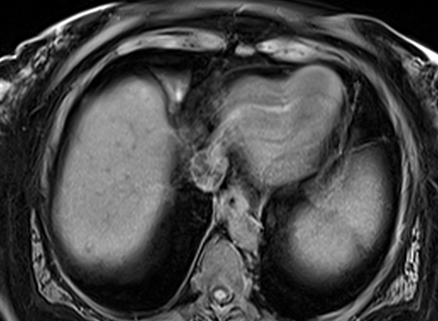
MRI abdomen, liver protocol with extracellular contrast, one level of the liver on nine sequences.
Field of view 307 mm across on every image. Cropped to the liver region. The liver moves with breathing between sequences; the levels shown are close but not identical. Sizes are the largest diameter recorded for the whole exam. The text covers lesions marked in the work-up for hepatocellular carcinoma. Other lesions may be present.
Image 1: Pre-contrast T1 with fat suppression. A lesion of 12 mm in segment VII is darker than the liver on pre-contrast T1.
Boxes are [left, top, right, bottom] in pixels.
Position of the lesion: [86, 240, 93, 254].
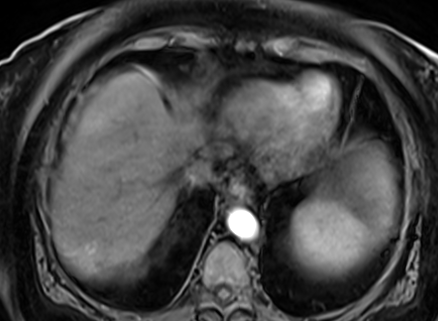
Image 2: Arterial phase, first of three in one breath-hold.
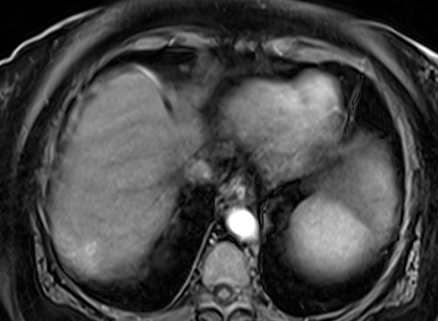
Image 3: Second of three arterial acquisitions.
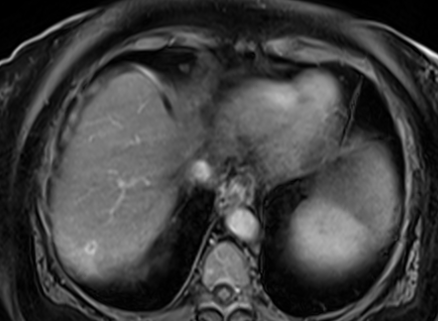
Image 4: Arterial phase, third of three in one breath-hold. The lesion enhances more than the liver in the arterial phase. Bounding box of the lesion: [85, 242, 96, 254].
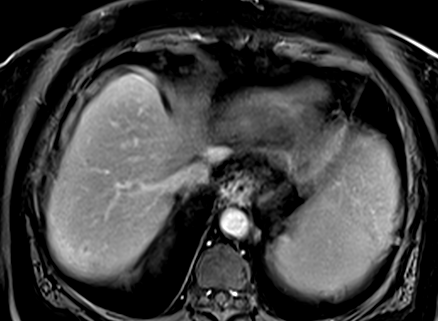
Image 5: T1 fat-sat after contrast, portal venous phase. The lesion does not wash out in the portal venous phase and has an enhancing capsule. Bounding box of the lesion: [81, 241, 90, 257].
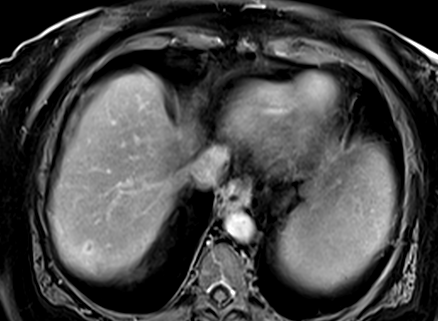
Image 6: Fat-suppressed T1, delayed phase. The lesion stays brighter than the liver in the delayed phase (no washout) and is bordered by an enhancing capsule. Bounding box of the lesion: [84, 240, 93, 254].
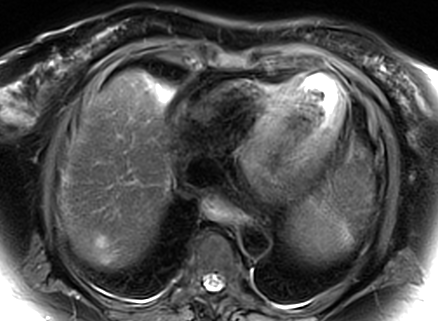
Image 7: T2 with fat suppression. The lesion is brighter than the liver on T2. The lesion lies within [97, 237, 106, 248].
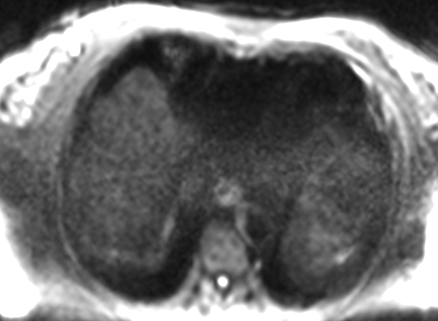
Image 8: DWI at high b-value (b = 800 s/mm²). The lesion cannot be told from the liver on high b-value diffusion.
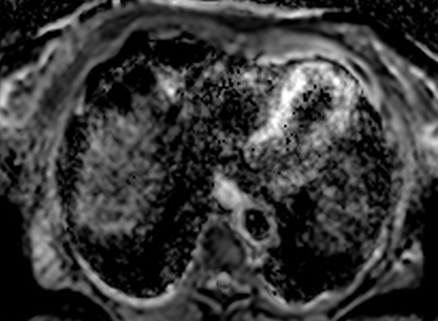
Image 9: ADC map. The lesion cannot be told from the liver on the ADC map.
No restricted diffusion is seen. LI-RADS LR-4. The radiologist's working diagnosis was a dysplastic nodule.